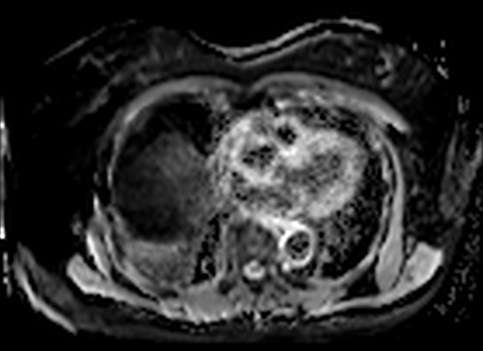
Hepatic MRI, apparent diffusion coefficient map, seven axial slices through the liver from superior to inferior.
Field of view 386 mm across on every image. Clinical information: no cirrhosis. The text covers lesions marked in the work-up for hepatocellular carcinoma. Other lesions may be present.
(1/7)
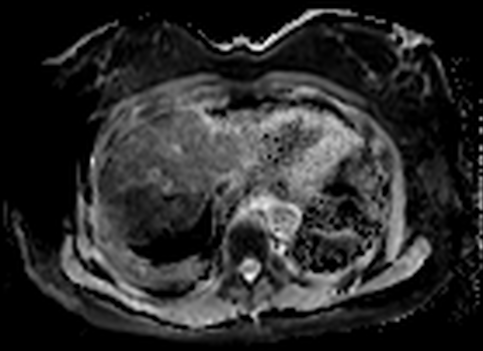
(2/7)
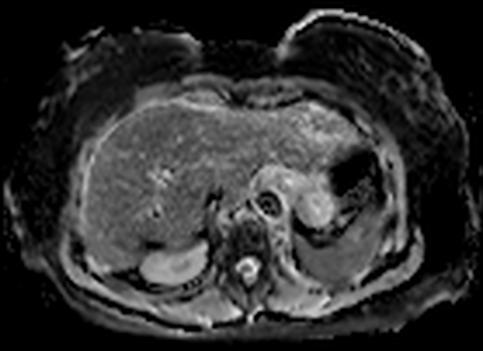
(3/7)
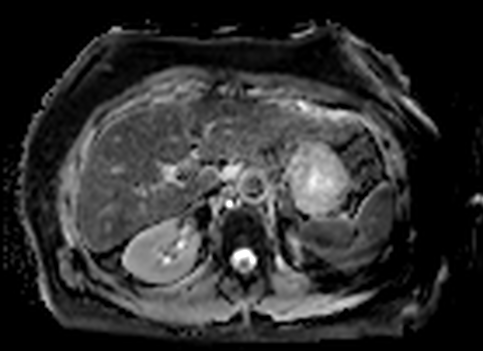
(4/7)
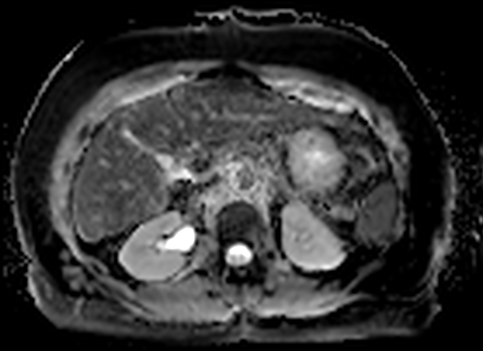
(5/7)
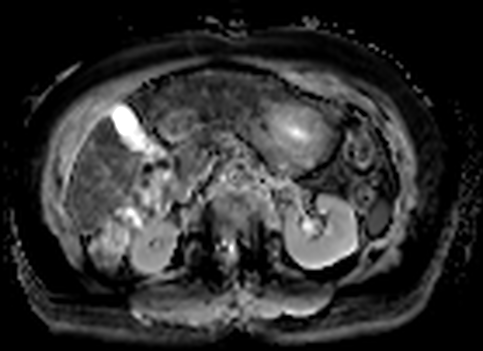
(6/7)
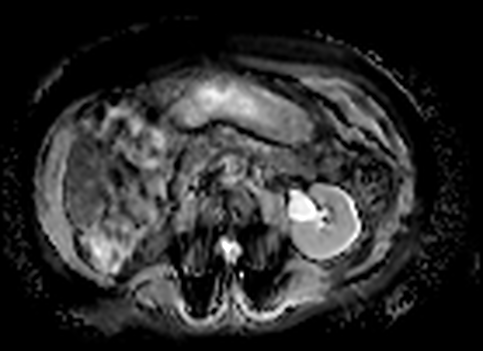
(7/7)
- Impression: This patient had no HCC.